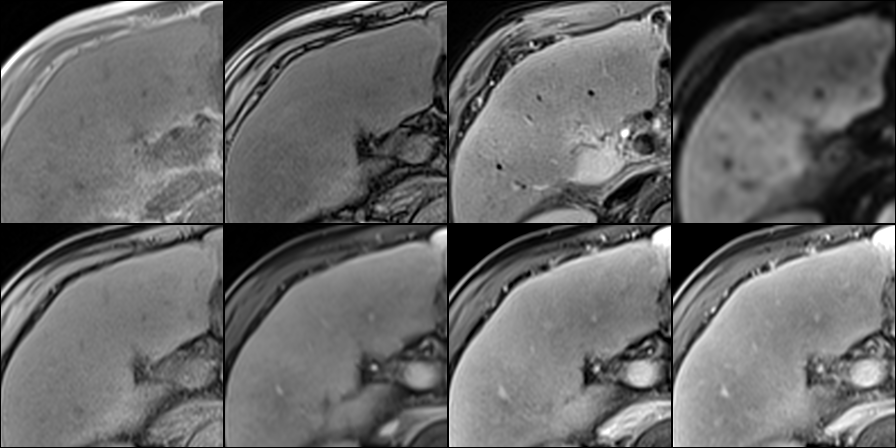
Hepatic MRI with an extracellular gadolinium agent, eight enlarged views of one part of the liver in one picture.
Tiles from left to right. Upper row: in-phase T1; opposed-phase T1; fat-suppressed T2; high-b DWI. Lower row: pre-contrast T1; early post-contrast T1; portal venous phase; delayed phase.
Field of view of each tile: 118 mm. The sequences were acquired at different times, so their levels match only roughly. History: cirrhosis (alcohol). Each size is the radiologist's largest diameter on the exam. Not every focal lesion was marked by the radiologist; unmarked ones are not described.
Impression: This patient had no HCC.